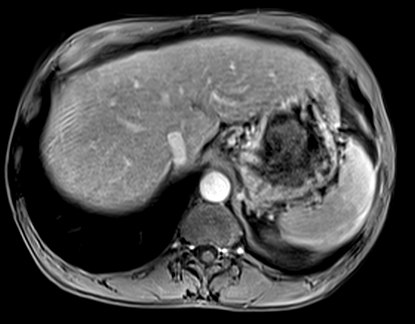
MRI abdomen, liver protocol, transverse image.
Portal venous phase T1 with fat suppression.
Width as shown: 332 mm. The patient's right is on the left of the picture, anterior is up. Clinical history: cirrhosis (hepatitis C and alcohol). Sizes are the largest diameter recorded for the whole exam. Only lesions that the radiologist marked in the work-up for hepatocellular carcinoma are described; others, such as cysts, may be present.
- Findings: 1.7 cm segment 8 observation. It is partly darker than the liver in the portal venous phase (subtle washout) and is bordered by an enhancing capsule. This slice passes off its center.
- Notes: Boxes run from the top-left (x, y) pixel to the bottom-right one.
- Position: Bounding box of the observation: (89, 71) to (100, 82).
- Impression: With all sequences, the radiologist's category is LR-5 (definitely HCC). Diagnosed as hepatocellular carcinoma on imaging.